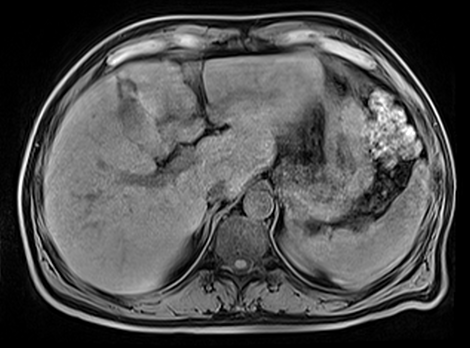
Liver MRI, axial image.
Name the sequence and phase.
Unenhanced T1 fat-sat.
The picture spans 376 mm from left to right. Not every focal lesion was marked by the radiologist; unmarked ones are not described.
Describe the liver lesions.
No HCC was found on this exam. Known cirrhosis.